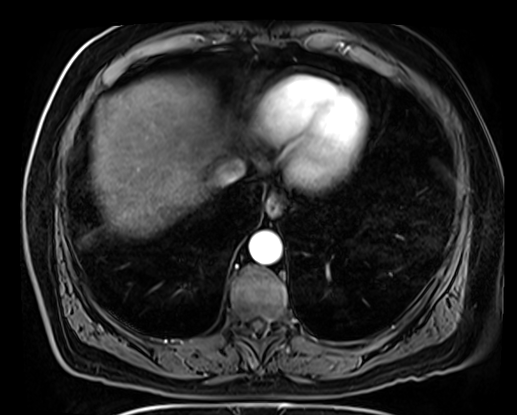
Liver MRI, axial image.
Arterial phase T1 with fat suppression.
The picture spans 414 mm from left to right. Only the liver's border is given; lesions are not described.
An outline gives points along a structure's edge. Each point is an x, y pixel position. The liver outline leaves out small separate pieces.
The liver's border passes through 170,74 185,75 204,82 223,101 223,118 226,128 226,153 207,170 204,184 205,197 197,204 180,212 167,215 145,230 134,234 121,234 116,232 111,226 103,208 101,194 96,182 96,128 99,113 106,101 124,88 145,80.